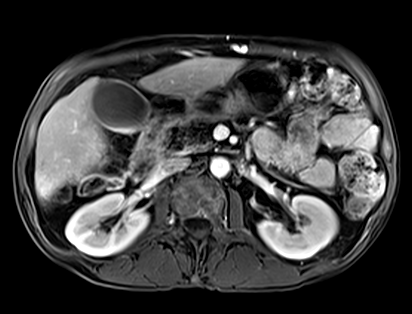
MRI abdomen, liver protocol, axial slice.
Portal venous phase T1 with fat suppression.
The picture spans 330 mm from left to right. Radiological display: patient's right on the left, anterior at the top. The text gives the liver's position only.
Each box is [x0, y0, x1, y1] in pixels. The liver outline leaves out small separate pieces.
Bounding box of the liver: [32, 80, 110, 199]. A separate part of the liver in this plane: [140, 59, 242, 94].